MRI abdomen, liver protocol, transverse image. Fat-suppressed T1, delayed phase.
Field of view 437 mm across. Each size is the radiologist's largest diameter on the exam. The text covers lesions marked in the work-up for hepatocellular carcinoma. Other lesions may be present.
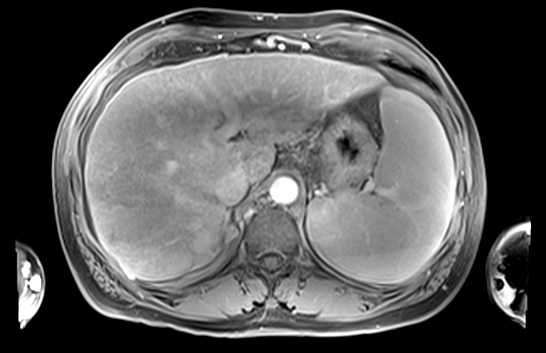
Findings: 13 mm nodule in segment VII. It washes out in the delayed phase and has an enhancing capsule.
Summary: With all sequences, the radiologist's category is LR-5, definitely HCC. HCC by imaging criteria.